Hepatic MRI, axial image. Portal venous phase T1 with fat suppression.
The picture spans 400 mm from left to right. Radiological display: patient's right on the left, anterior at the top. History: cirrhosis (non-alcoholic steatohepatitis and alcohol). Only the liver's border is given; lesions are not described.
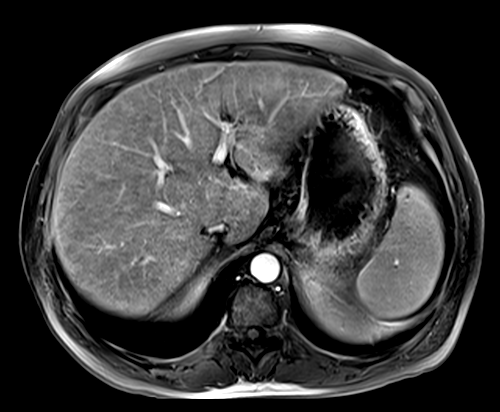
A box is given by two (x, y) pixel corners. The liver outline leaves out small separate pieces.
Bounding box of the liver: (51, 65)-(344, 310).